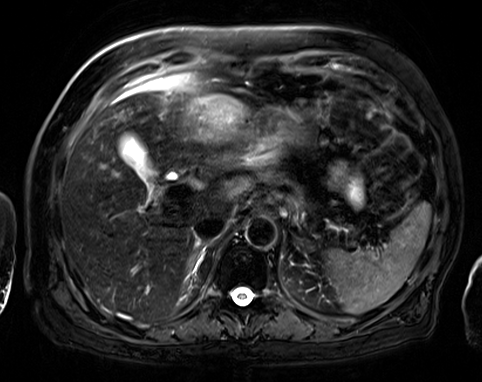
Liver MRI, axial slice.
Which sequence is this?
T2 fat-sat.
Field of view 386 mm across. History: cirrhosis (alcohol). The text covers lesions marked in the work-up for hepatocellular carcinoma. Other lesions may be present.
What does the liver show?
62 mm observation in segments 2 and 3. It is brighter than the liver on T2.
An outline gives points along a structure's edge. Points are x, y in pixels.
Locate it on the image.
Outline of the observation: 210,95 229,96 242,105 241,124 234,133 232,140 225,145 198,143 189,137 186,129 185,120 192,104 197,99.
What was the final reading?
On the whole exam it was read as LR-5 (definitely HCC). Diagnosed as hepatocellular carcinoma on imaging.